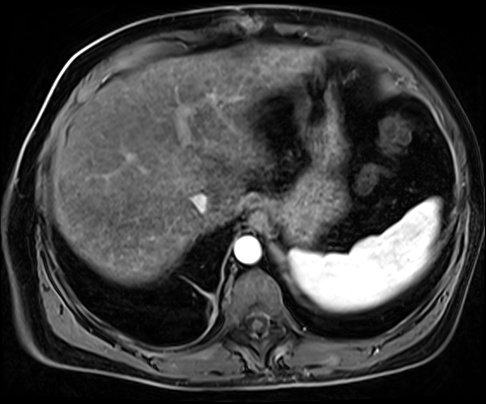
Hepatic MRI, axial slice.
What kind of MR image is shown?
T1 fat-sat after contrast, arterial phase.
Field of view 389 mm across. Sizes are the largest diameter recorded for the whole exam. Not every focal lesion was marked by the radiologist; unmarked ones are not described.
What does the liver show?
No HCC was found on this exam. Background: cirrhosis.